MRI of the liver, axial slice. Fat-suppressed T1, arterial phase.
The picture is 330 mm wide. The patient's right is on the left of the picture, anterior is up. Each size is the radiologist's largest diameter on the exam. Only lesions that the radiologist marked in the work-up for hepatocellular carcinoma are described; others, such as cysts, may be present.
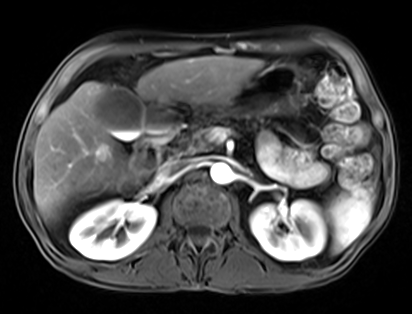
Description: 15 mm segment 5 nodule. It shows arterial phase hyperenhancement.
Impression: On the whole exam it was read as LI-RADS category LR-4 (probably HCC). Biopsy showed moderately differentiated hepatocellular carcinoma.